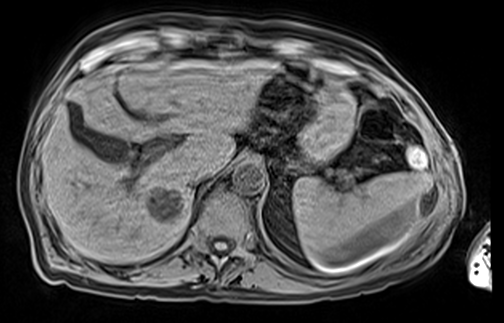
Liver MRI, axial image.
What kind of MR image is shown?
Pre-contrast T1 with fat suppression.
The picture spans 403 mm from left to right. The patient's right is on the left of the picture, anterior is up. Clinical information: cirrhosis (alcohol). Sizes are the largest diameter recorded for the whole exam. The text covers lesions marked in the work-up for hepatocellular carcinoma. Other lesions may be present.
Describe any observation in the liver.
A 3.5 cm mass in segment 7 is seen. It is darker than the liver on pre-contrast T1.